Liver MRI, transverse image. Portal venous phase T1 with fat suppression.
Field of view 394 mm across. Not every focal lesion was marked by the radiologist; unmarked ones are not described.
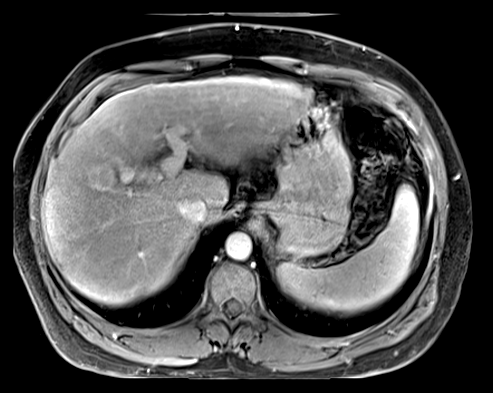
Description: This image shows a lesion in segment VIII. It has nearly the same signal as the liver in the portal venous phase. The radiologist also recorded an enhancing capsule in the portal venous phase. Washout in the portal venous phase was recorded for this lesion and is subtle at most on this image.
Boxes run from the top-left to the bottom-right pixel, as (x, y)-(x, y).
Bounding box of the lesion: (83, 167)-(114, 192).
Impression: With all sequences, the radiologist's category is LR-5 (definitely HCC). Diagnosed as hepatocellular carcinoma on imaging.